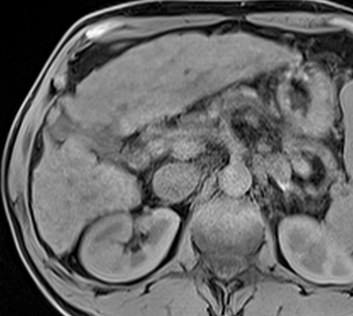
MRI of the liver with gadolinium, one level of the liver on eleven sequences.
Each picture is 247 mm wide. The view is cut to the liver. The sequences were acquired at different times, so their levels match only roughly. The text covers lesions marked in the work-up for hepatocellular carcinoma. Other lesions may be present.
1. Pre-contrast T1 with fat suppression. A 29 mm nodule in segment 5 has nearly the same signal as the liver on pre-contrast T1.
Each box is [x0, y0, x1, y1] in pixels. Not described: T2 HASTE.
Position of the nodule: [64, 138, 95, 168].
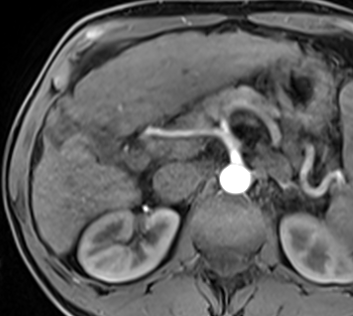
2. First of three arterial acquisitions.
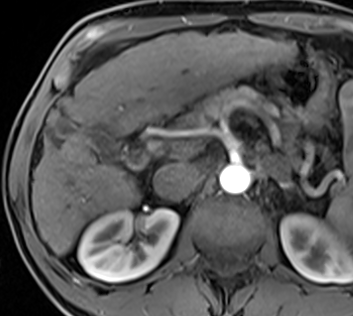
3. Arterial phase, second of three in one breath-hold.
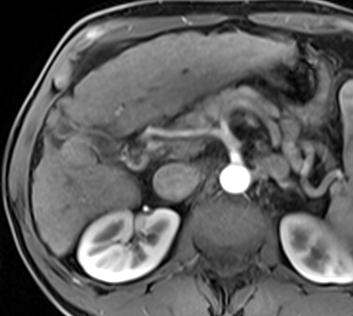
4. Third of three arterial acquisitions. The nodule is brighter than the liver in the arterial phase. The nodule lies within [61, 139, 92, 165].
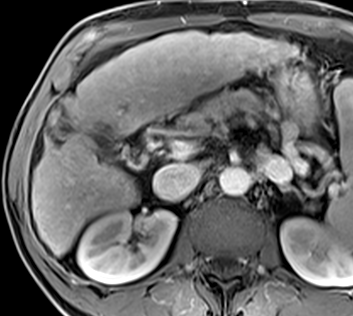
5. Fat-suppressed T1, portal venous phase. The nodule is about isointense to the liver in the portal venous phase. The nodule lies within [60, 140, 95, 171].
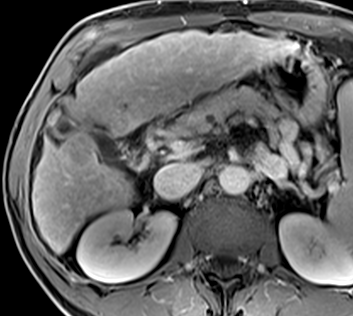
6. Fat-suppressed T1, delayed phase. The nodule is darker than the liver in the delayed phase (washout). Bounding box of the nodule: [64, 138, 93, 164].
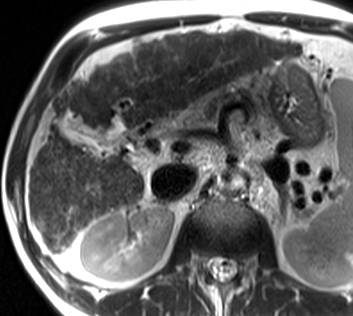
7. Single-shot T2 without fat suppression.
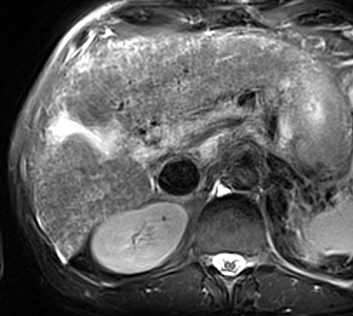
8. T2 fat-sat. The nodule is about isointense to the liver on T2. Bounding box of the nodule: [61, 137, 96, 166].
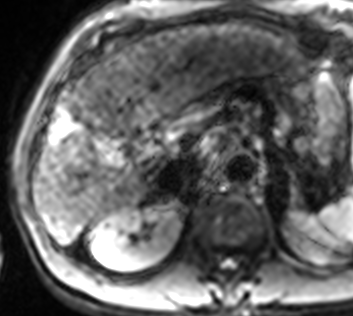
9. DWI at low b-value, b50. The nodule lies within [66, 132, 95, 167].
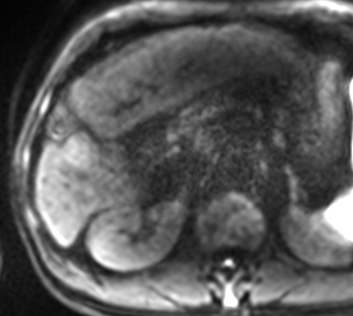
10. Diffusion-weighted, high b-value (b = 800 s/mm²). The nodule has high signal on high b-value diffusion. Bounding box of the nodule: [66, 132, 95, 167].
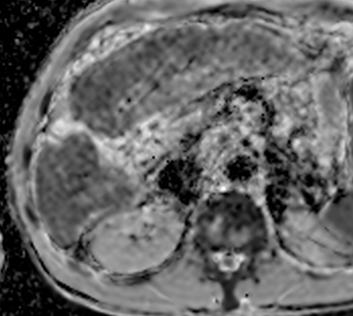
11. ADC map. The nodule can be seen on the ADC map. Bounding box of the nodule: [63, 134, 99, 172].
{"findings": "The radiologist also recorded an enhancing capsule.", "impression": "Nodule of 29 mm in segment 5. Major features: arterial phase hyperenhancement, washout and an enhancing capsule. LR-5, definitely HCC. Tissue diagnosis: well differentiated HCC."}